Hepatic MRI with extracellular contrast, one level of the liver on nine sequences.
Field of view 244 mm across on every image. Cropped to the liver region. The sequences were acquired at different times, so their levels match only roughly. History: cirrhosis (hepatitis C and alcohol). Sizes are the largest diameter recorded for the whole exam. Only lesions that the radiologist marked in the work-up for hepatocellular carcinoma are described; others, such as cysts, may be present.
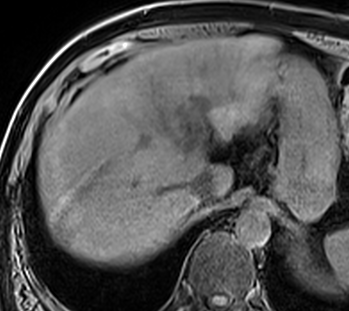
1. Fat-suppressed T1 before contrast. The 9 mm observation in segment 4 is not visible on pre-contrast T1.
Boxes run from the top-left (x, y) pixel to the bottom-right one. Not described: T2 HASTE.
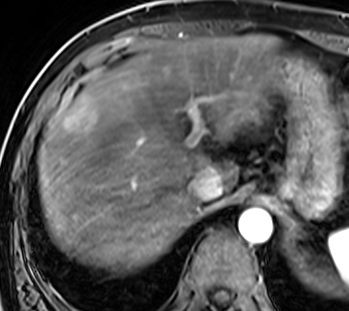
2. T1 fat-sat after contrast, arterial phase. The observation in segment 4 enhances more than the liver in the arterial phase. The observation in segment 4 lies within (164, 66) to (170, 75).
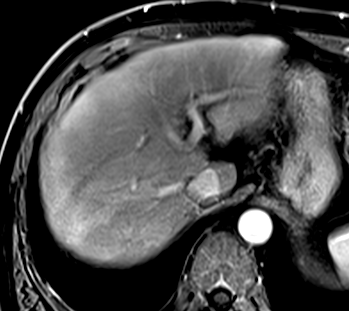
3. Fat-suppressed T1, portal venous phase. The observation in segment 4 has nearly the same signal as the liver in the portal venous phase and shows no capsule. Bounding box of the observation in segment 4: (162, 66) to (171, 74).
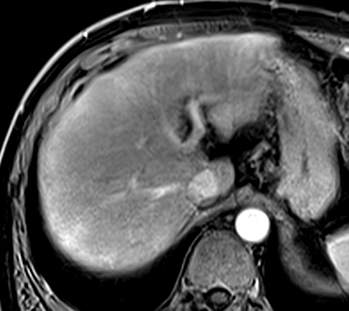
4. T1 fat-sat after contrast, delayed phase. The observation in segment 4 cannot be told from the liver in the delayed phase.
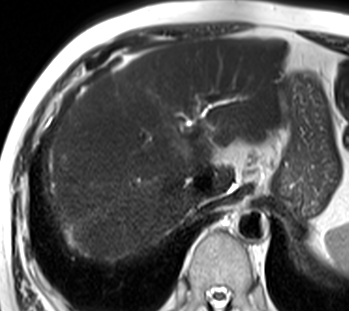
5. Single-shot T2 without fat suppression.
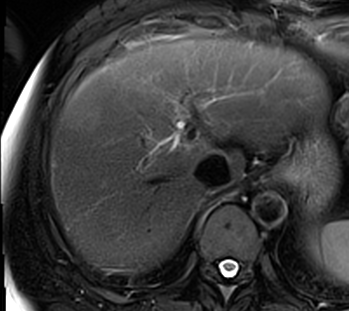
6. Fat-suppressed T2. The observation in segment 4 is not visible on T2.
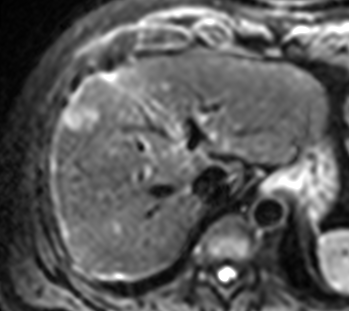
7. Diffusion-weighted, low b-value, b50. Position of the observation in segment 4: (161, 80) to (168, 90).
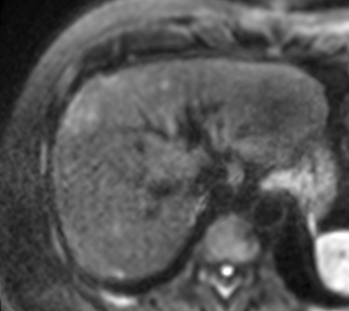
8. DWI at high b-value (b = 800 s/mm²). The observation in segment 4 is brighter than the liver on high b-value diffusion. Position of the observation in segment 4: (161, 80) to (168, 90).
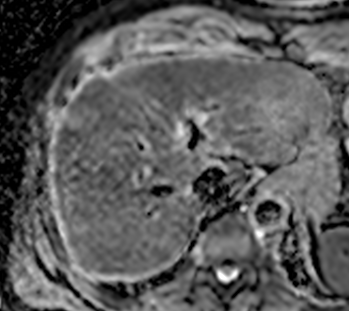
9. ADC map. The observation in segment 4 cannot be told from the liver on the ADC map.
Findings: The radiologist also recorded washout in the portal venous phase, which is at most subtle on these images.
Summary: 9 mm segment 4 observation. LR-4 (probably HCC). The radiologist's working diagnosis was a dysplastic nodule. Another marked finding is a 3.5 cm segment 8 observation (LR-5, biopsy-proven HCC).